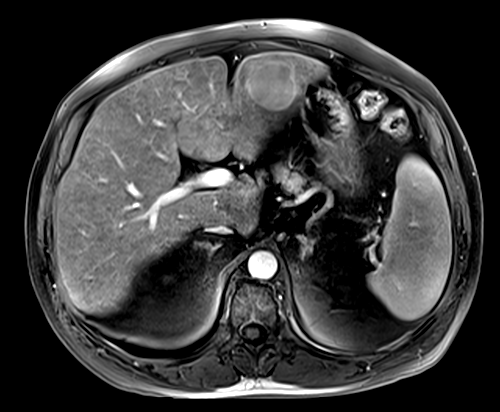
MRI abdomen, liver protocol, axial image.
Portal venous phase T1 with fat suppression.
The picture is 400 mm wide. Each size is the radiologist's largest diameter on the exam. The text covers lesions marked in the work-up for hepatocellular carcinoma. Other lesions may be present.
Description: 4.2 cm lesion in segment III. It is brighter than the liver in the portal venous phase and has an enhancing capsule. The radiologist also recorded washout in the portal venous phase, which is hard to see on this image.
IMPRESSION: With all sequences, the radiologist's category is LR-5 (definitely HCC). Diagnosed as hepatocellular carcinoma on imaging.